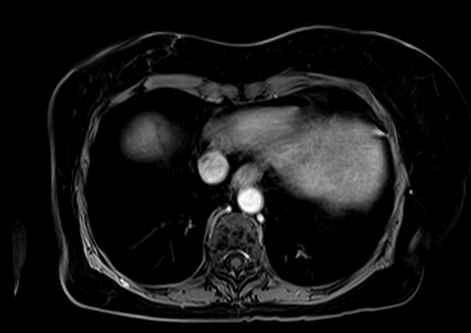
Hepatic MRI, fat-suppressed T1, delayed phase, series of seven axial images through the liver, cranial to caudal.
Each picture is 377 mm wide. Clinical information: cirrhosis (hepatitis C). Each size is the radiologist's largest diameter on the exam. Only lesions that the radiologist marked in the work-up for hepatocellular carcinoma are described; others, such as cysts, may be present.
(1/7)
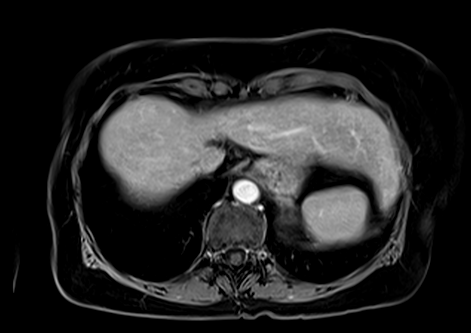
(2/7)
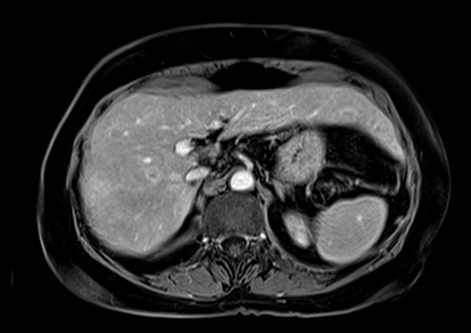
(3/7) A 16 mm lesion in segment 8 shows no washout in the delayed phase and has an enhancing capsule.
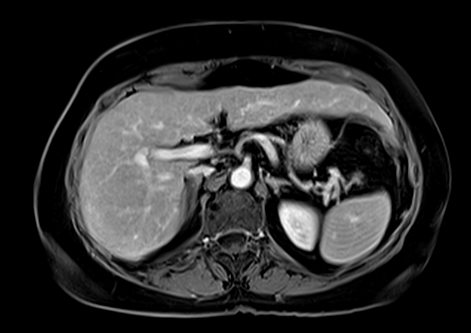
(4/7)
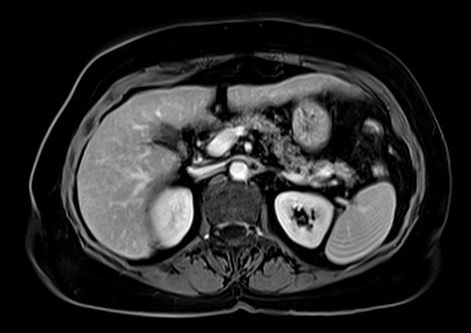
(5/7)
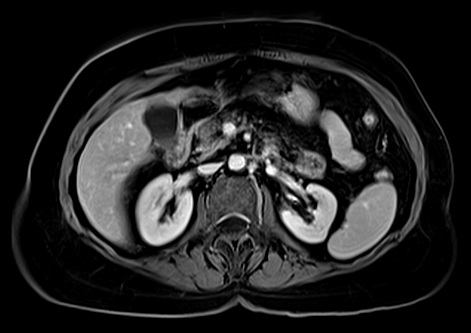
(6/7)
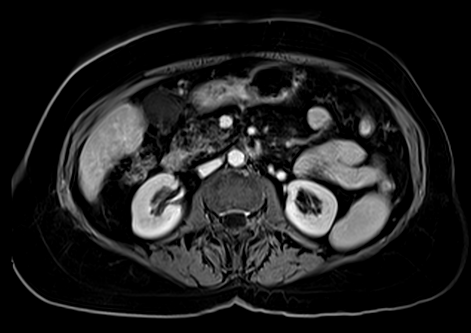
(7/7)
Conclusion: One lesion marked on this exam: 16 mm segment 8 lesion, recorded as HCC. Recorded pattern: single tumor; Barcelona criteria: very early stage. Background liver as recorded for the exam: mild cirrhotic distortion.